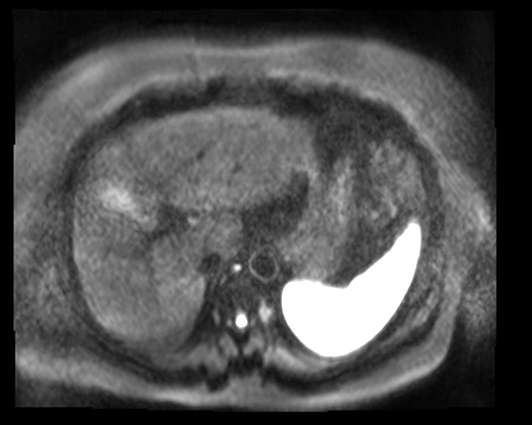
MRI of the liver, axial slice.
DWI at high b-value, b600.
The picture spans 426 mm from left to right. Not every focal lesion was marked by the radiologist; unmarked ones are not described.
IMPRESSION: No HCC was found on this exam. Background: cirrhosis.